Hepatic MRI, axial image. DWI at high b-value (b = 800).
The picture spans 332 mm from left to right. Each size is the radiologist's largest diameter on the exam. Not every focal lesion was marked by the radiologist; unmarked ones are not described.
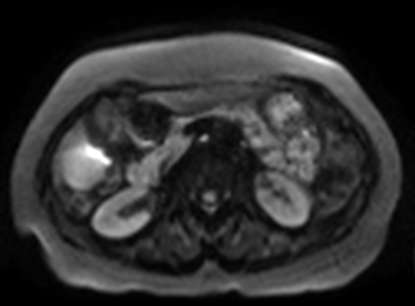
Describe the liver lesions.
This image shows a mass of 47 mm in segment V. It can be seen on high b-value diffusion.
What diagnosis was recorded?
Reading of the full exam: LR-5 (definitely HCC). Tissue diagnosis: well differentiated HCC.